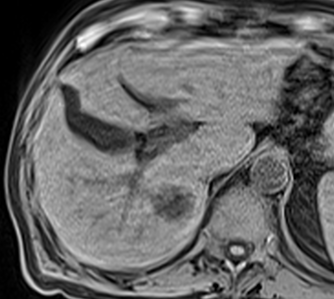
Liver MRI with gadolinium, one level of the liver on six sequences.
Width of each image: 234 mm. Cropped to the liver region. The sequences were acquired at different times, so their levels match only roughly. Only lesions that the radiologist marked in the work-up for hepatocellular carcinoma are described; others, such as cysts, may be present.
Image 1 of 6: Fat-suppressed T1 before contrast. A 35 mm segment VII lesion is darker than the liver on pre-contrast T1.
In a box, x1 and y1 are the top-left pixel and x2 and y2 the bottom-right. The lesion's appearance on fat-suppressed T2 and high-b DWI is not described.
The lesion lies within x1=151 y1=185 x2=197 y2=226.
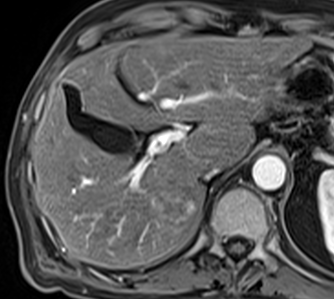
Image 2 of 6: Fat-suppressed T1, arterial phase. The lesion shows arterial phase hyperenhancement. The lesion lies within x1=154 y1=186 x2=197 y2=225.
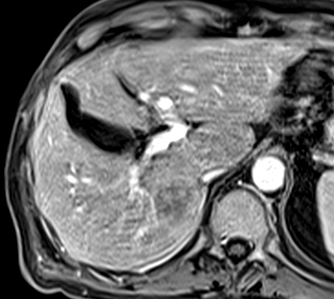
Image 3 of 6: Portal venous phase T1 with fat suppression. The lesion shows washout in the portal venous phase. Bounding box of the lesion: x1=151 y1=184 x2=197 y2=225.
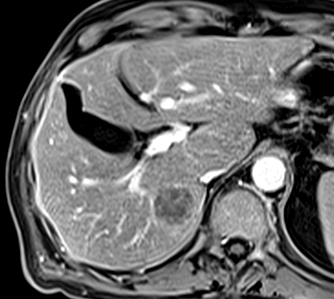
Image 4 of 6: Fat-suppressed T1, delayed phase. The lesion shows washout in the delayed phase and is bordered by an enhancing capsule. Bounding box of the lesion: x1=151 y1=184 x2=197 y2=225.
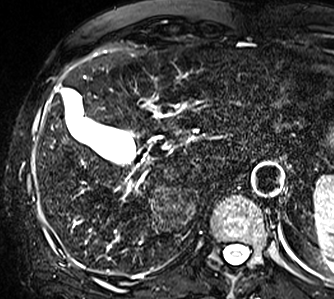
Image 5 of 6: Fat-suppressed T2.
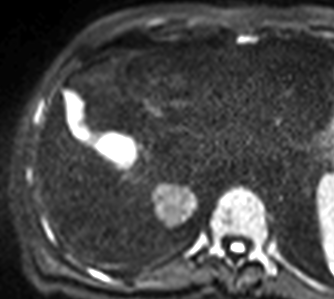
Image 6 of 6: DWI at high b-value, b600.
Further features on the exam: fat in the lesion. LR-5 (definitely HCC). Biopsy: well differentiated hepatocellular carcinoma.